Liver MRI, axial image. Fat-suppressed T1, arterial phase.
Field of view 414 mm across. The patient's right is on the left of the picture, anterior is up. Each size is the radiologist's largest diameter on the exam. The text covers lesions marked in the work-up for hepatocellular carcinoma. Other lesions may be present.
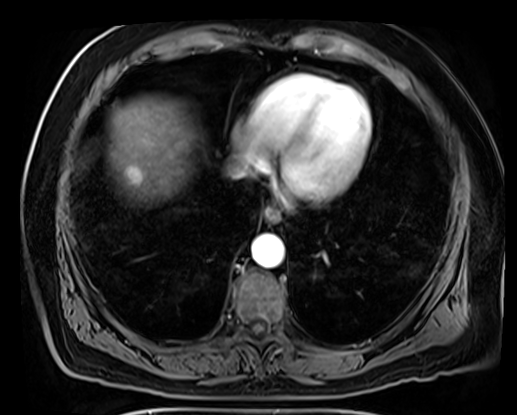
- Findings: 19 mm segment VIII observation. It shows arterial phase hyperenhancement.
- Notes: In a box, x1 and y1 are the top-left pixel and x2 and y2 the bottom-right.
- Position: The observation lies within x1=125 y1=167 x2=141 y2=184.
- Impression: With all sequences, the radiologist's category is LI-RADS LR-4. Recorded as a presumed dysplastic nodule; not diagnosed as HCC.